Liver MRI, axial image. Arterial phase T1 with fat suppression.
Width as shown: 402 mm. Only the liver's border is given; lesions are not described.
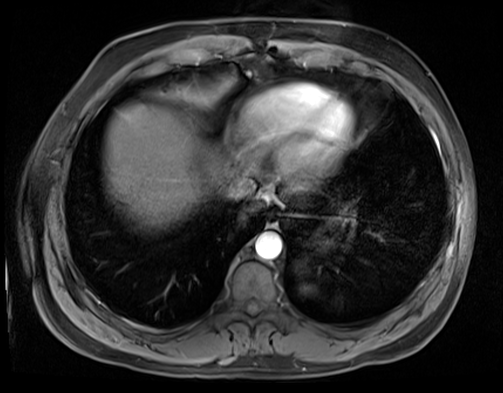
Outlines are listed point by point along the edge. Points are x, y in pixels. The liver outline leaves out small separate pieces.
The outline of the liver runs through 135,104 161,106 187,119 202,131 202,135 206,141 221,154 225,162 225,169 218,179 214,189 195,212 175,225 159,231 149,231 140,228 126,218 114,201 106,179 106,156 109,151 109,140 113,122 121,111.